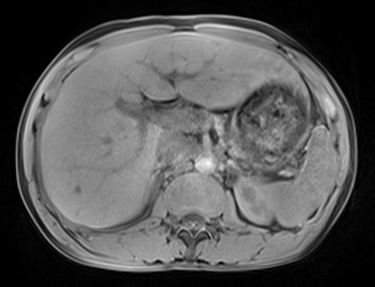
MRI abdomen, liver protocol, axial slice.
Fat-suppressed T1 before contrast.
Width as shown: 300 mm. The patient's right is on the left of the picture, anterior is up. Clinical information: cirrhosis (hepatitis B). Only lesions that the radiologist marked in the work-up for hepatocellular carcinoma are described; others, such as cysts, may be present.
Description: There is a 1.4 cm observation in segment 5. It has nearly the same signal as the liver on pre-contrast T1.
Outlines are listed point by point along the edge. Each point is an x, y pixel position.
Outline of the observation: 115,118 120,118 122,120 123,128 119,132 114,132 113,129 113,120.
IMPRESSION: On the whole exam it was read as LR-5 (definitely HCC). HCC by imaging criteria.